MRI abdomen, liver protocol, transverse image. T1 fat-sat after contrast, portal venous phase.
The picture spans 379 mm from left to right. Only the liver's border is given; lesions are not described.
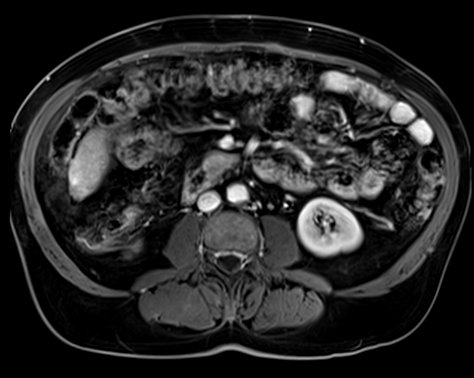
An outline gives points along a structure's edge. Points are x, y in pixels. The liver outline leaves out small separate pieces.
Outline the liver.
The liver's border passes through 90,135 98,135 101,137 101,149 104,156 102,170 95,183 82,196 77,196 72,190 72,168 80,155 84,143.